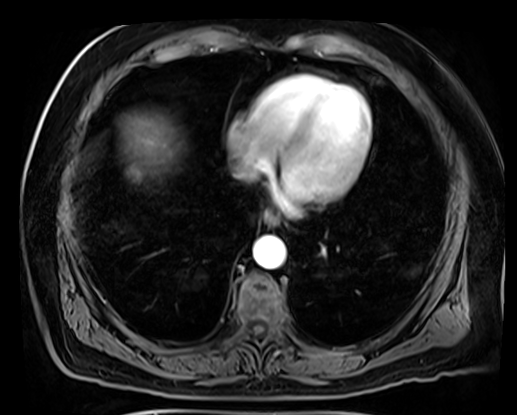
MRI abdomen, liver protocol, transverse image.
T1 fat-sat after contrast, arterial phase.
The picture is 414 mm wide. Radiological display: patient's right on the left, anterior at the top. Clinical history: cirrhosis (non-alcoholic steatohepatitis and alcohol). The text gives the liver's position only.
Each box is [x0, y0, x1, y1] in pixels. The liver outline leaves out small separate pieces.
Bounding box of the liver: [123, 114, 176, 175].